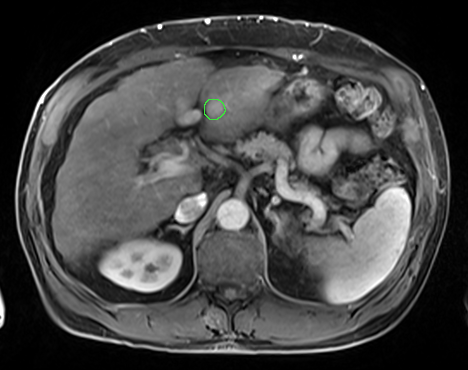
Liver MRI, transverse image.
Fat-suppressed T1, arterial phase.
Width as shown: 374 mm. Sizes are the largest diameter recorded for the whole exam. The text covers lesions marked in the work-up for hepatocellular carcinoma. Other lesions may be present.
Findings: There is a 16 mm nodule in segment 3. It is hyperenhancing in the arterial phase.
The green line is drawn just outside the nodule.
Summary: On the whole exam it was read as LR-4 (probably HCC). Biopsy: moderately differentiated hepatocellular carcinoma.